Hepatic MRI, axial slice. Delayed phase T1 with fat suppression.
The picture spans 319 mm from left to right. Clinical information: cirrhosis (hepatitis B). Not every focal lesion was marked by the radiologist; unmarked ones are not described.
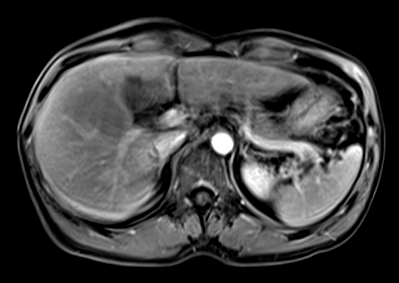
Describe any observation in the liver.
A lesion of 18 mm in segment III is seen. It is darker than the liver in the delayed phase (washout). The radiologist also recorded an enhancing capsule in the delayed phase.